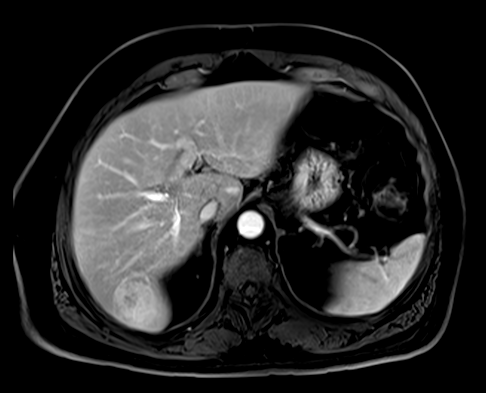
MRI abdomen, liver protocol, transverse image.
T1 fat-sat after contrast, portal venous phase.
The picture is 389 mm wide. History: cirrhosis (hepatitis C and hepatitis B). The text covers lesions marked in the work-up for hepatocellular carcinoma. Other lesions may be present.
Description: 50 mm mass in segments VI and VII. It remains hyperintense to the liver in the portal venous phase without washout. An enhancing capsule in the portal venous phase was recorded for this lesion. There is a 14 mm nodule in segment I. It remains hyperintense to the liver in the portal venous phase without washout and shows no capsule.
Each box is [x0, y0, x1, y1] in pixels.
The mass in segments VI and VII lies within [112, 282, 156, 325]. The nodule in segment I lies within [225, 188, 238, 195].